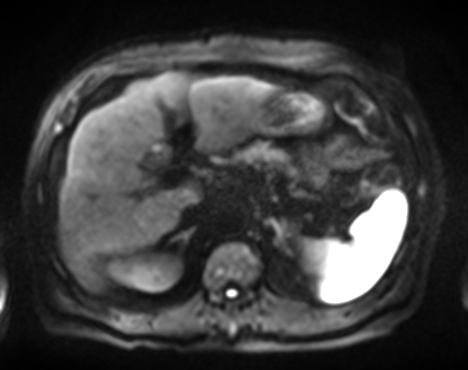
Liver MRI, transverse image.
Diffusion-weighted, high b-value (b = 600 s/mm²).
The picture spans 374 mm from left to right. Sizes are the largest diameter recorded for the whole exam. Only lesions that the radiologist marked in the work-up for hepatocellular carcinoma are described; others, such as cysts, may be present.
16 mm observation in segment III. It is mildly hyperintense on high b-value diffusion.
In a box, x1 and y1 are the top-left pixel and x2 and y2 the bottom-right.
Position of the observation: x1=198 y1=113 x2=216 y2=129.